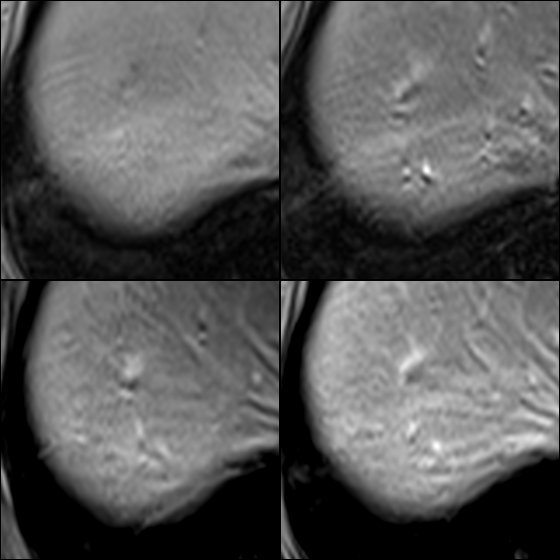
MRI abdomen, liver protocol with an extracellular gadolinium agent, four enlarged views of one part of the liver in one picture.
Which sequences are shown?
Top row, left to right: pre-contrast T1; arterial phase. Bottom row: portal venous phase; delayed phase.
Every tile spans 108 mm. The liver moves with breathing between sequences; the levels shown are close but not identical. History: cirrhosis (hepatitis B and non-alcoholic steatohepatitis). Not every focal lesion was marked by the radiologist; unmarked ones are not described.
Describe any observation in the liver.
No hepatocellular carcinoma was diagnosed in this patient.